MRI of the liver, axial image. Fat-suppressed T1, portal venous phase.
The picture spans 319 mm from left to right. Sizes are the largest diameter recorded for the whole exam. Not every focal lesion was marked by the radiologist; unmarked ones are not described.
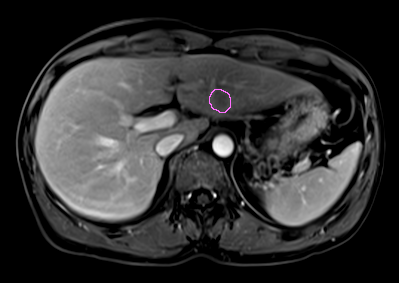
Reading: An 18 mm nodule in segment 3 is seen. It shows washout in the portal venous phase. The radiologist also recorded an enhancing capsule in the portal venous phase.
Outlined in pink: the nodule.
Conclusion: On the whole exam it was read as LR-5, definitely HCC. Tissue diagnosis: moderately differentiated HCC.